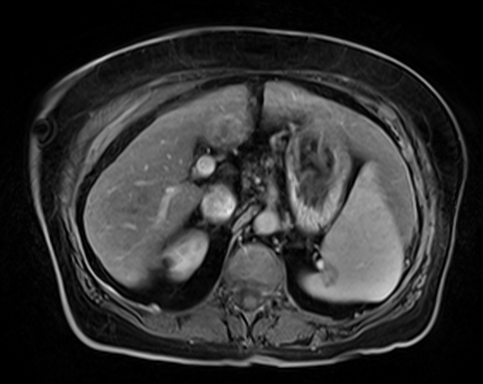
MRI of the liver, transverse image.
Fat-suppressed T1, arterial phase.
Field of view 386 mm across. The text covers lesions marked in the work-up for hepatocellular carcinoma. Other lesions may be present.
- Findings: This image shows a 44 mm segment 4 lesion. It has nearly the same signal as the liver in the arterial phase. The radiologist also recorded arterial phase hyperenhancement, which is hard to see on this image.
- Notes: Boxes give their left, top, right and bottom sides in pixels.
- Position: Bounding box of the lesion: left=206, top=111, right=251, bottom=151.
- Impression: On the whole exam it was read as LI-RADS LR-5. HCC by imaging criteria.